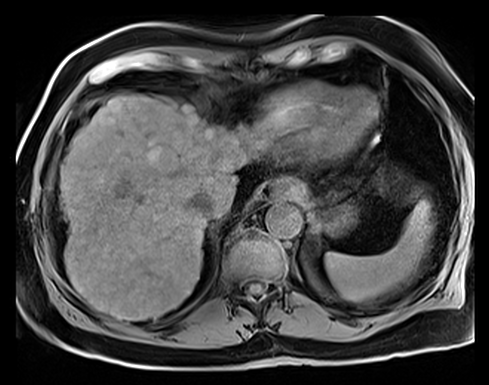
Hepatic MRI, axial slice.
Fat-suppressed T1 before contrast.
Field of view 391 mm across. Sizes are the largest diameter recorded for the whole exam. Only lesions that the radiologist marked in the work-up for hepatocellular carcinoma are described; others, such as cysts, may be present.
{"findings": "A 31 mm mass in segment 4 is seen. It has nearly the same signal as the liver on pre-contrast T1.",
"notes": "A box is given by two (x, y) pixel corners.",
"position": "Position of the mass: (148, 144)-(180, 172)."}